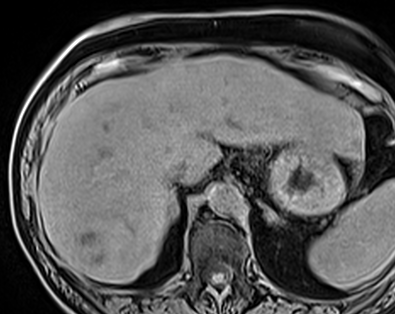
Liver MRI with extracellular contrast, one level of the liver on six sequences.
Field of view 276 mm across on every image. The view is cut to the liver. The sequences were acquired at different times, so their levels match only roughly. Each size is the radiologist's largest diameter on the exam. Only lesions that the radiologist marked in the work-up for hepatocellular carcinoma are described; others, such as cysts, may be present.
Image 1: Fat-suppressed T1 before contrast.
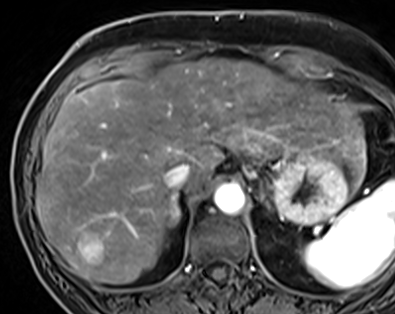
Image 2: T1 fat-sat after contrast, arterial phase. A 30 mm observation in segment 7 is hyperenhancing in the arterial phase.
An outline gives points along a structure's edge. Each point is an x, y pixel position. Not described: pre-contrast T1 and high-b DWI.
The outline of the observation runs through (85, 231) (99, 234) (99, 239) (103, 246) (103, 252) (101, 260) (97, 265) (90, 265) (78, 247) (80, 238).
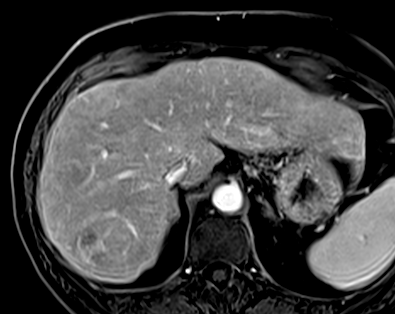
Image 3: Fat-suppressed T1, portal venous phase. The observation shows washout in the portal venous phase. Outline of the observation: (88, 227) (93, 229) (95, 233) (100, 236) (102, 247) (108, 254) (108, 262) (95, 262) (79, 248) (77, 244) (77, 234).
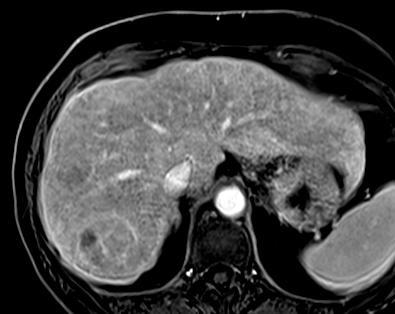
Image 4: Fat-suppressed T1, delayed phase. The observation washes out in the delayed phase. The outline of the observation runs through (84, 229) (88, 229) (93, 234) (100, 237) (102, 250) (108, 256) (108, 260) (105, 263) (91, 263) (84, 258) (80, 251) (80, 235).
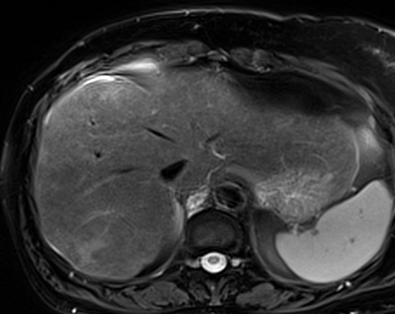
Image 5: Fat-suppressed T2. The observation is mildly hyperintense on T2. The outline of the observation runs through (83, 229) (95, 229) (99, 240) (99, 247) (102, 250) (102, 256) (98, 261) (88, 255) (86, 248) (81, 242) (81, 232).
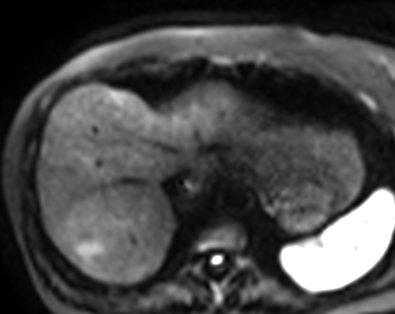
Image 6: DWI at high b-value.
Reading: An enhancing capsule was recorded for this lesion.
Conclusion: Observation of 30 mm in segment 7. Also recorded: fat in the lesion. LI-RADS LR-5. Diagnosed as hepatocellular carcinoma on imaging.